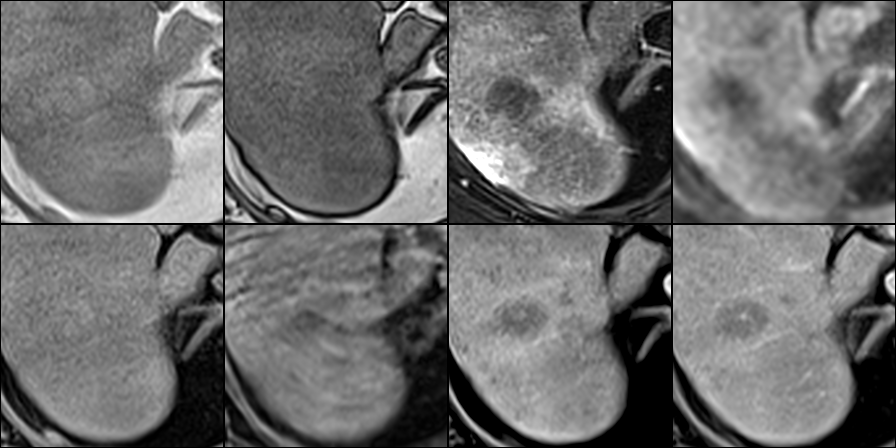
MRI abdomen, liver protocol with extracellular contrast, eight enlarged views of one part of the liver in one picture.
Tiles from left to right. Upper row: in-phase T1; opposed-phase T1; fat-suppressed T2; high-b DWI. Lower row: pre-contrast T1; arterial phase; portal venous phase; delayed phase.
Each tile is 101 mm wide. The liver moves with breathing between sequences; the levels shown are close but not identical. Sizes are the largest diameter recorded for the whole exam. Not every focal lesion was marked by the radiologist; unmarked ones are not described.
This patient had no HCC. Known cirrhosis.